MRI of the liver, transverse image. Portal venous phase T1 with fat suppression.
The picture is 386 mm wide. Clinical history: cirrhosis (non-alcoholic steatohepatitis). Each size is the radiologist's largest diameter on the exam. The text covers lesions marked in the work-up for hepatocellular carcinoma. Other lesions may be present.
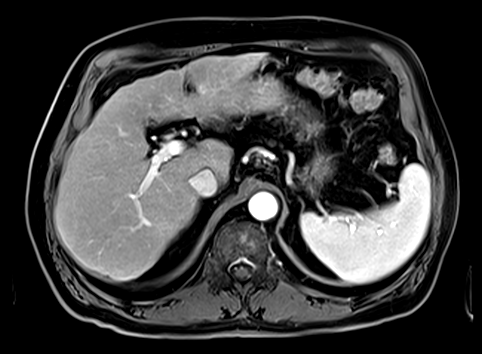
{"findings": "A 10 mm segment III observation is seen. It is brighter than the liver in the portal venous phase. The radiologist also recorded an enhancing capsule in the portal venous phase. Washout in the portal venous phase was recorded for this lesion but is not obvious on this image.", "impression": "Reading of the full exam: LI-RADS LR-5. Diagnosed as hepatocellular carcinoma on imaging."}